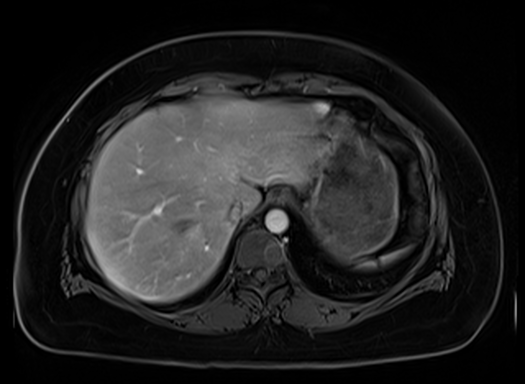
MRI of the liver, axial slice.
T1 fat-sat after contrast, arterial phase.
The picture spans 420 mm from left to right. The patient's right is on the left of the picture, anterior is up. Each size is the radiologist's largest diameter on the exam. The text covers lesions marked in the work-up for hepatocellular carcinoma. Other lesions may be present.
Description: This image shows a 2.1 cm segment 7 observation. It enhances more than the liver in the arterial phase. This slice passes off its center.
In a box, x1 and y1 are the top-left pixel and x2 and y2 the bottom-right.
The observation lies within x1=187 y1=226 x2=201 y2=239.